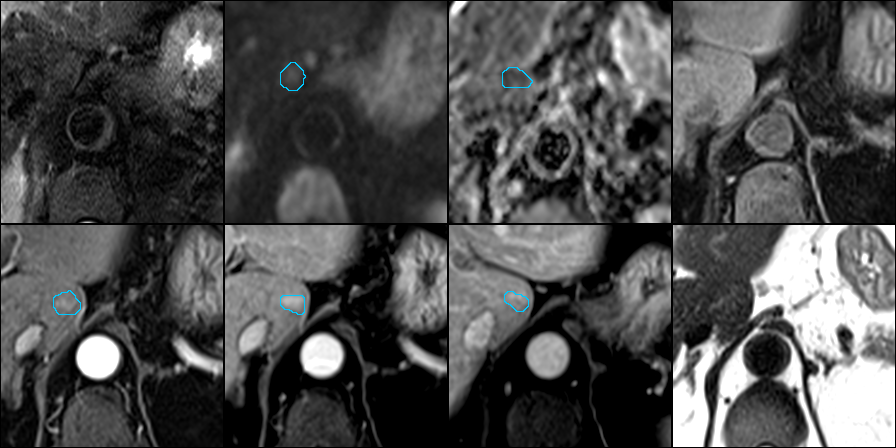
Hepatic MRI with extracellular contrast, a panel of eight enlarged axial views of the same region.
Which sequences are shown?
Top row, left to right: fat-suppressed T2; high-b DWI; ADC map; pre-contrast T1. Bottom row: arterial phase; portal venous phase; delayed phase; T2 HASTE.
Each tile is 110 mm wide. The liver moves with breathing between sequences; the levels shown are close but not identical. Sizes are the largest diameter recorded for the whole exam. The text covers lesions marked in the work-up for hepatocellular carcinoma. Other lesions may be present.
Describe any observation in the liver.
An observation of 14 mm in segment I is seen. It is hyperintense on high b-value diffusion. It is dark on the ADC map. It shows arterial phase hyperenhancement. It remains hyperintense to the liver in the portal venous phase without washout and shows no capsule. It has nearly the same signal as the liver in the delayed phase. It has no correlate on T2 or on pre-contrast T1.
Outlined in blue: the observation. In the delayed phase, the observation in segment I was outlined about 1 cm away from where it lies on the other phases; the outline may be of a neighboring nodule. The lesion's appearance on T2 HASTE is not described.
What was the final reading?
14 mm observation in segment I. Major LI-RADS features recorded: arterial phase hyperenhancement and washout. LI-RADS LR-5. Diagnosed as hepatocellular carcinoma on imaging.